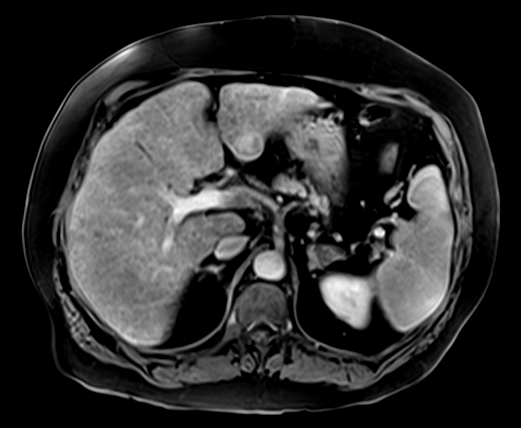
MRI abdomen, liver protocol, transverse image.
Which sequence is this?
Delayed phase T1 with fat suppression.
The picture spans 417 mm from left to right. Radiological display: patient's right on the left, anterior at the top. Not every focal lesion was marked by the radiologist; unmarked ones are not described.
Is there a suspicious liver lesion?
A 25 mm segment 3 lesion is seen. It is brighter than the liver in the delayed phase and is bordered by an enhancing capsule. The radiologist also recorded washout in the delayed phase, which is hard to see on this image.
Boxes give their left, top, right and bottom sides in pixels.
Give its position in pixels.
Position of the lesion: left=234, top=133, right=262, bottom=160.
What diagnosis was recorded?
With all sequences, the radiologist's category is LI-RADS LR-5. HCC by imaging criteria.